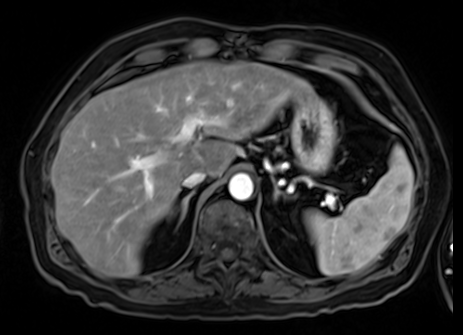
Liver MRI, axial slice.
T1 fat-sat after contrast, arterial phase.
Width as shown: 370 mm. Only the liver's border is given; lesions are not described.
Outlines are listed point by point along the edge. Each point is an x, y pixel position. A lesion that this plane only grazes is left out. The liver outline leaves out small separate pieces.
The liver's border passes through (185, 63) (270, 65) (285, 75) (302, 80) (303, 87) (302, 90) (290, 97) (276, 111) (262, 133) (237, 139) (241, 149) (241, 160) (236, 167) (225, 173) (200, 174) (184, 182) (177, 188) (171, 207) (162, 219) (161, 224) (141, 246) (143, 273) (140, 279) (133, 282) (117, 282) (109, 280) (95, 272) (81, 255) (78, 254) (78, 252) (69, 244) (60, 231) (59, 224) (57, 222) (52, 197) (52, 168) (59, 153) (61, 133) (68, 119) (83, 107) (89, 99) (104, 93) (107, 90) (130, 84) (149, 74) (165, 71) (176, 65).